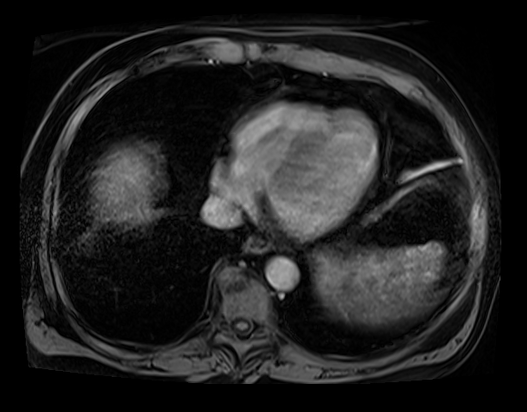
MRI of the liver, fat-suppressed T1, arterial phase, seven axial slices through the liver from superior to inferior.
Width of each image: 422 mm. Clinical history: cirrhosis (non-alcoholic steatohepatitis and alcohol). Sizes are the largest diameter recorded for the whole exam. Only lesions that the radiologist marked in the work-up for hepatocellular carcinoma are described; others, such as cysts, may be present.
Image 1 of 7
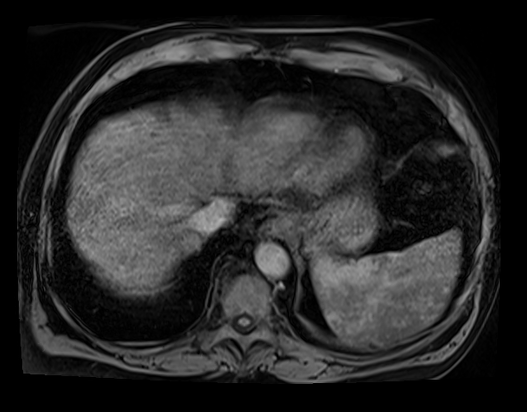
Image 2 of 7
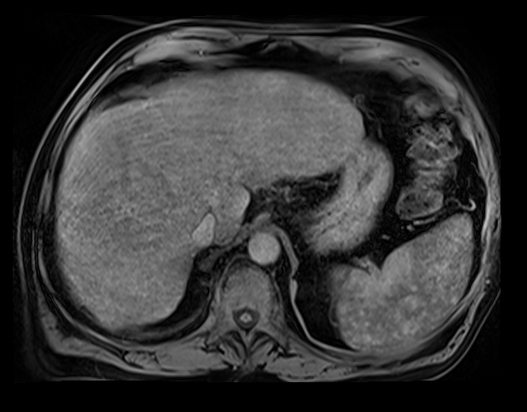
Image 3 of 7
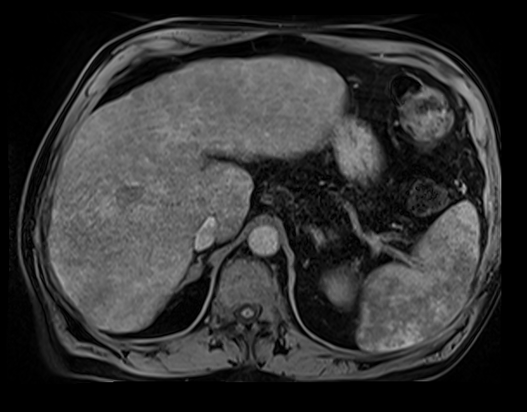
Image 4 of 7
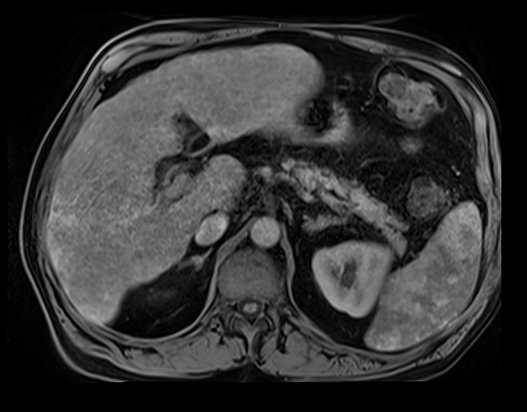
Image 5 of 7
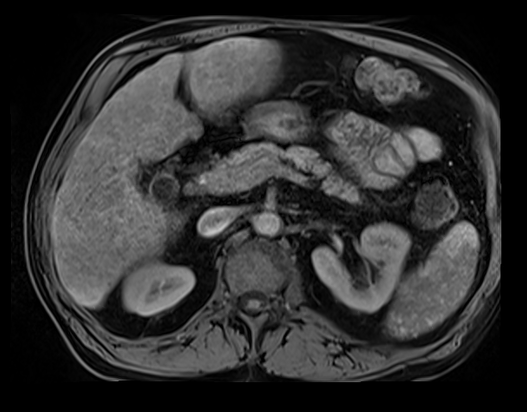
Image 6 of 7
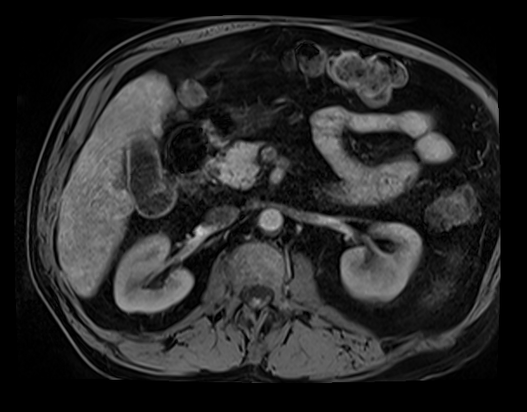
Image 7 of 7
Conclusion: This patient had no HCC.